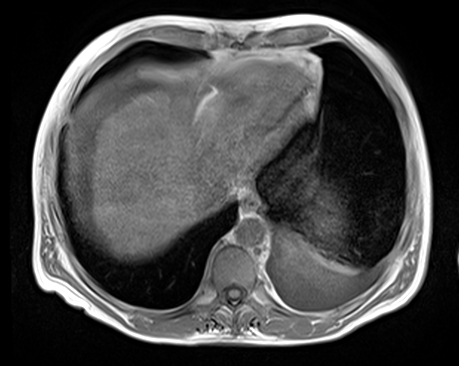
Hepatic MRI, dual-echo T1, three levels, in-phase then opposed-phase.
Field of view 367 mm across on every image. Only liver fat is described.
1. In-phase T1.
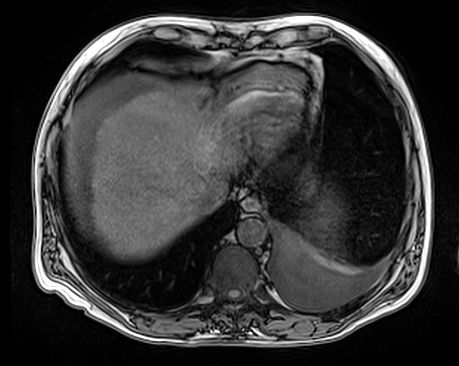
2. Opposed-phase T1.
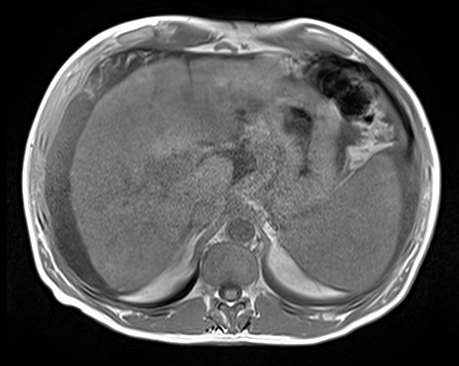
3. In-phase T1.
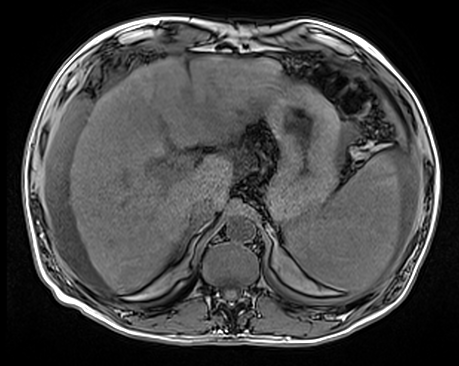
4. T1 out-of-phase.
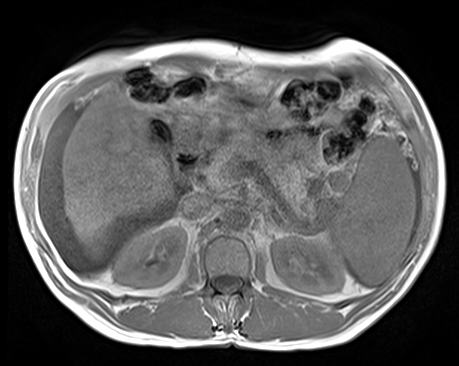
5. T1 in-phase.
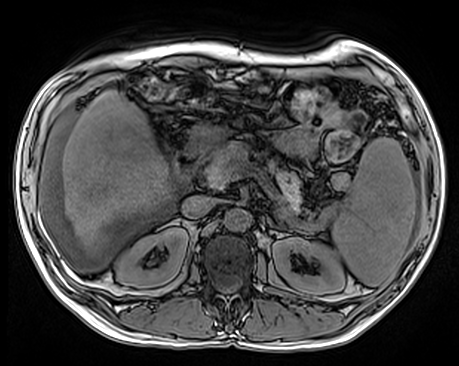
6. T1 out-of-phase.
- Findings: There is no clear signal loss from in-phase to opposed-phase.
- Impression: No hepatic steatosis was recorded.